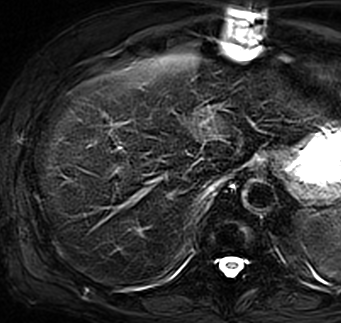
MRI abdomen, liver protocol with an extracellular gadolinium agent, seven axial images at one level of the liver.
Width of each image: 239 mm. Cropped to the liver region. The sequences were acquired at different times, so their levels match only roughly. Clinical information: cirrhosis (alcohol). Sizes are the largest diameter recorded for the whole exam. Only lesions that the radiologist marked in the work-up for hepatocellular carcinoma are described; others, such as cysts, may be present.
Image 1 of 7: T2 fat-sat. A nodule in segments 2 and 4 is mildly hyperintense on T2.
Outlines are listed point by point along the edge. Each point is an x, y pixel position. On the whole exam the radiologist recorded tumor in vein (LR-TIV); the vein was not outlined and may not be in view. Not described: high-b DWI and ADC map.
Outline of the nodule: 196,111 218,111 220,118 230,127 230,129 228,132 212,141 201,141 189,127 189,116.
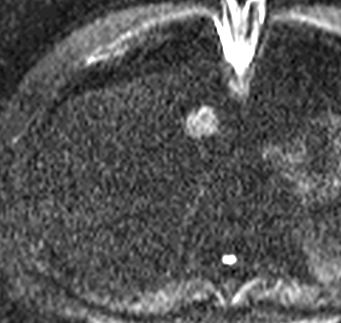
Image 2 of 7: DWI at high b-value, b800.
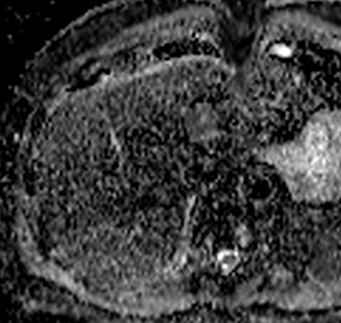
Image 3 of 7: Apparent diffusion coefficient map.
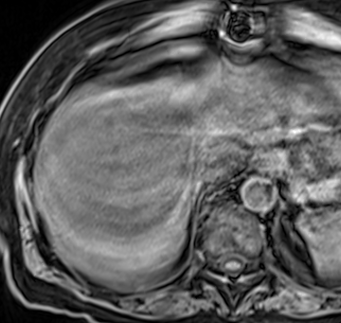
Image 4 of 7: Fat-suppressed T1 before contrast. The nodule is brighter than the liver on pre-contrast T1. Outline of the nodule: 218,114 224,118 225,123 227,124 228,134 224,136 213,149 207,149 195,144 189,135 190,129 193,125 201,116.
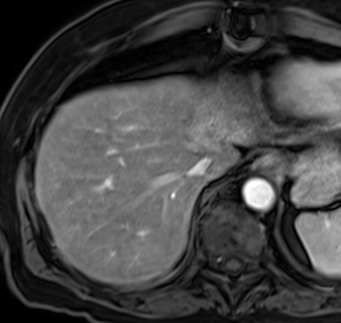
Image 5 of 7: T1 fat-sat after contrast, arterial phase. The nodule is hyperenhancing in the arterial phase. Outline of the nodule: 217,113 220,113 224,117 227,123 228,133 225,134 213,148 208,148 195,143 189,134 190,127 200,115.
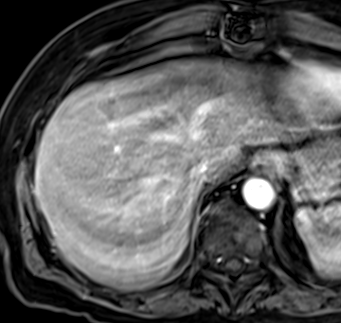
Image 6 of 7: Portal venous phase T1 with fat suppression. The nodule shows subtle washout in the portal venous phase and is bordered by an enhancing capsule. Outline of the nodule: 217,113 220,113 224,117 227,123 228,133 225,134 213,148 208,148 195,143 189,134 190,127 200,115.
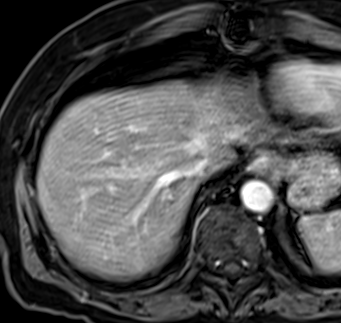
Image 7 of 7: Delayed phase T1 with fat suppression. The nodule is brighter than the liver in the delayed phase. Outline of the nodule: 216,116 219,116 222,119 223,124 225,125 226,136 223,137 211,151 206,151 193,145 187,136 191,127 201,117 207,118.
- Findings: It is cut away from its widest part on these views.
- Impression: Nodule in segments 2 and 4. Biopsy: well differentiated hepatocellular carcinoma.